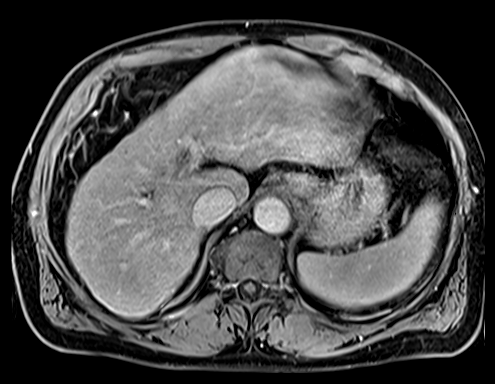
Liver MRI, transverse image.
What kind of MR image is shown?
T1 fat-sat after contrast, portal venous phase.
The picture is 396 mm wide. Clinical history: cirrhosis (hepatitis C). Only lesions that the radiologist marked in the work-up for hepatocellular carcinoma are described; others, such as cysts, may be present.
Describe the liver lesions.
This image shows a 21 mm segment 6 observation. It has nearly the same signal as the liver in the portal venous phase. The radiologist also recorded washout in the portal venous phase, which is at most subtle on this image.
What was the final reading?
With all sequences, the radiologist's category is LI-RADS category LR-5 (definitely HCC). Biopsy showed well differentiated hepatocellular carcinoma.